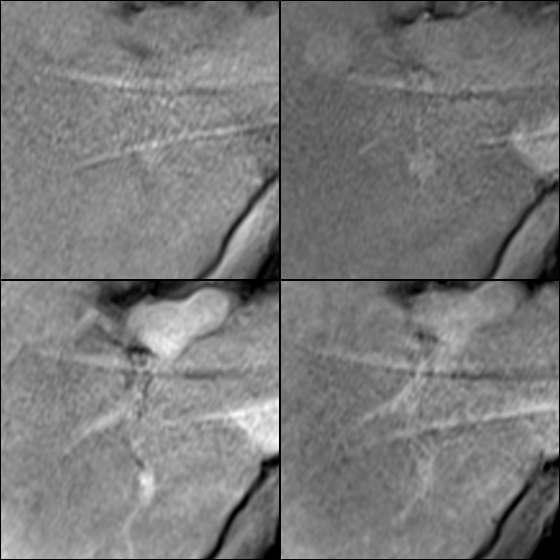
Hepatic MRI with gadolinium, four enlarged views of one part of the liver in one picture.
Tiles from left to right. Upper row: pre-contrast T1; arterial phase. Lower row: portal venous phase; delayed phase.
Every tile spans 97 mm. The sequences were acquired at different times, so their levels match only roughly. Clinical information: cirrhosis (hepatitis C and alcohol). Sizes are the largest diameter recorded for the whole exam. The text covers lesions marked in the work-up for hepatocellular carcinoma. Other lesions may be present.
FINDINGS: There is a nodule of 11 mm in segment 6. It is about isointense to the liver on pre-contrast T1. It enhances more than the liver in the arterial phase. It has no correlate in the portal venous phase or in the delayed phase.
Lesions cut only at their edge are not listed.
Impression: 11 mm segment 6 nodule. Major LI-RADS features recorded: arterial phase hyperenhancement. LR-3, intermediate probability of malignancy. The radiologist's working diagnosis was a dysplastic nodule. A further nodule in segment 8 is also in view (LR-5, HCC by imaging).